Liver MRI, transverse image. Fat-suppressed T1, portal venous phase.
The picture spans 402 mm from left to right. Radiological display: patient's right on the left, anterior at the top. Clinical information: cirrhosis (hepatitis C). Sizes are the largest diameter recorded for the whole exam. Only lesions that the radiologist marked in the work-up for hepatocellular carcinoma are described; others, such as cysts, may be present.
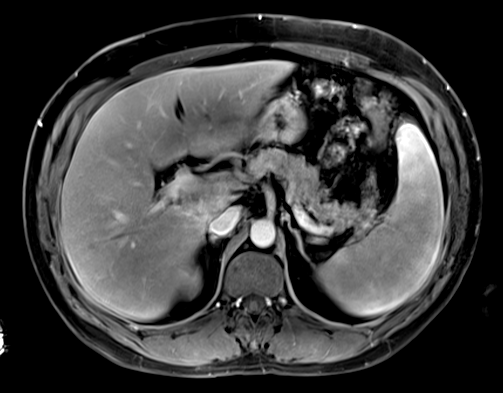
Description: 7.0 cm lesion in segment I. It shows washout in the portal venous phase. This slice passes off its center. An enhancing capsule in the portal venous phase was recorded for this lesion.
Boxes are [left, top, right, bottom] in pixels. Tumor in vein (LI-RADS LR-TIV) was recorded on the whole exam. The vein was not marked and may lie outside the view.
The lesion lies within [182, 173, 236, 214].
Summary: Recorded as hepatocellular carcinoma.